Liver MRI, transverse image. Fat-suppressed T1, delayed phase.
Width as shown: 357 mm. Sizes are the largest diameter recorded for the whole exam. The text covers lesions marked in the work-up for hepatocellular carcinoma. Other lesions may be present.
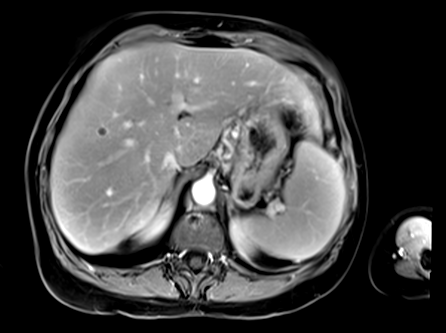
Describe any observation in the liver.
1.2 cm lesion in segment 8. It is darker than the liver in the delayed phase. The radiologist also recorded an enhancing capsule in the delayed phase.
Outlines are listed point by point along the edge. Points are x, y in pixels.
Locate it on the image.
Outline of the lesion: 99,126 104,126 107,129 106,136 100,137 98,135 96,129.
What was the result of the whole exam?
On the whole exam it was read as LR-4 (probably HCC). Biopsy: moderately differentiated hepatocellular carcinoma.